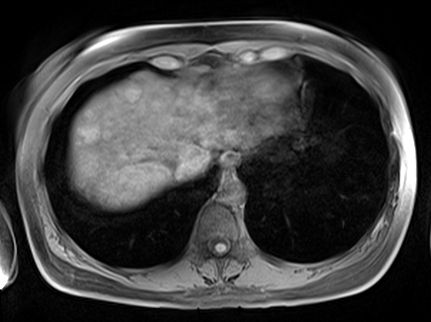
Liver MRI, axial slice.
Pre-contrast T1 with fat suppression.
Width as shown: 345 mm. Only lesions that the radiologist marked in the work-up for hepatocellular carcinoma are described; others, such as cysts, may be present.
Reading: There is a 16 mm lesion in segment VIII. It has high signal on pre-contrast T1. A lesion of 12 mm in segment IV is seen. It has high signal on pre-contrast T1.
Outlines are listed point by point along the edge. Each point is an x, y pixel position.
Outline of the lesion in segment VIII: 89,129 95,129 99,132 98,139 90,144 87,143 84,139 84,134. Outline of the lesion in segment IV: 129,90 135,90 138,93 138,99 133,101 129,100 126,95.